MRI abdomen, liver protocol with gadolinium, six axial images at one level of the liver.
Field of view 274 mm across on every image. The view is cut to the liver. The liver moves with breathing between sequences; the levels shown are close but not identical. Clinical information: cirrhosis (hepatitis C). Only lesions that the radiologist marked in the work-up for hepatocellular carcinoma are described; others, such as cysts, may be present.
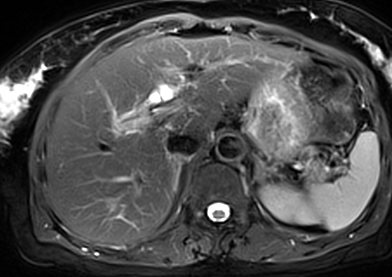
Image 1 of 6: T2 with fat suppression. A 14 mm nodule in segment 6 is brighter than the liver on T2.
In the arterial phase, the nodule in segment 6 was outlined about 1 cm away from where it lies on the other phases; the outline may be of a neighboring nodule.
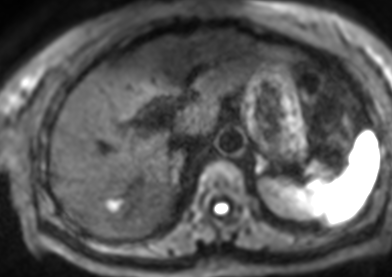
Image 2 of 6: DWI at high b-value (b = 800). The nodule has high signal on high b-value diffusion.
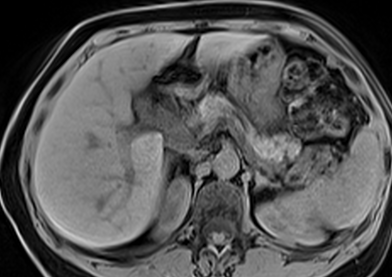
Image 3 of 6: Unenhanced T1 fat-sat. The nodule is hypointense on pre-contrast T1.
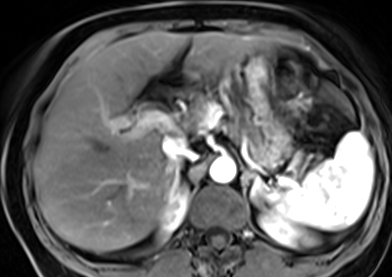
Image 4 of 6: T1 fat-sat after contrast, arterial phase. The nodule has nearly the same signal as the liver in the arterial phase.
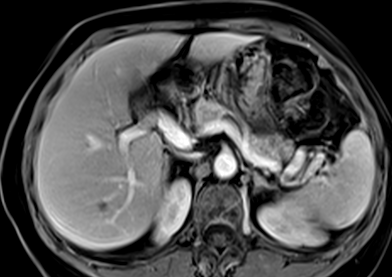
Image 5 of 6: Fat-suppressed T1, portal venous phase. The nodule washes out in the portal venous phase.
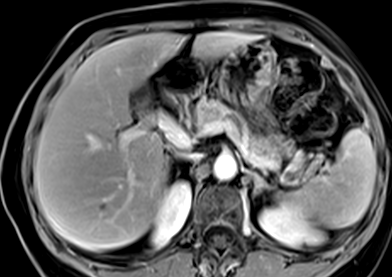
Image 6 of 6: Delayed phase T1 with fat suppression. The nodule washes out in the delayed phase.
IMPRESSION: 14 mm nodule in segment 6. LR-M, probably or definitely malignant, not specific for HCC. Tissue diagnosis: moderately differentiated HCC.